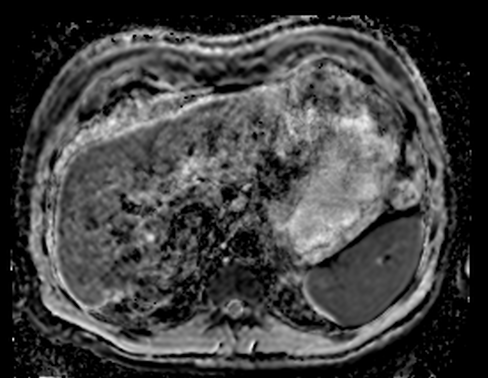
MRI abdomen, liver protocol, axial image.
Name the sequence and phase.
Apparent diffusion coefficient map.
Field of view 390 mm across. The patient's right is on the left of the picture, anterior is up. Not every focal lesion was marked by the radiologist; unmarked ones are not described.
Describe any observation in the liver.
This patient had no HCC. Background: cirrhosis.